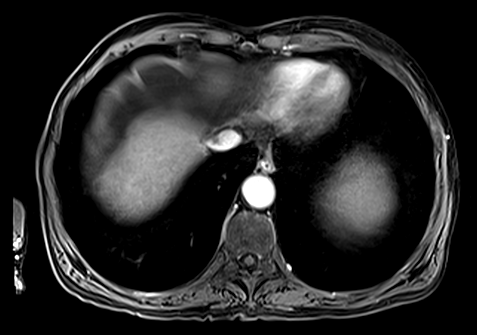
MRI abdomen, liver protocol, T1 fat-sat after contrast, delayed phase, seven axial slices through the liver from superior to inferior.
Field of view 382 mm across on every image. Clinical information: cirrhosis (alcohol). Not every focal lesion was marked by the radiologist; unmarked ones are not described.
(1/7)
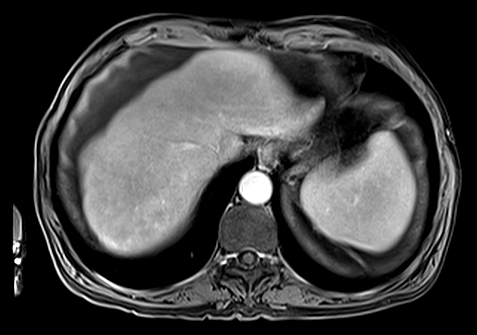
(2/7)
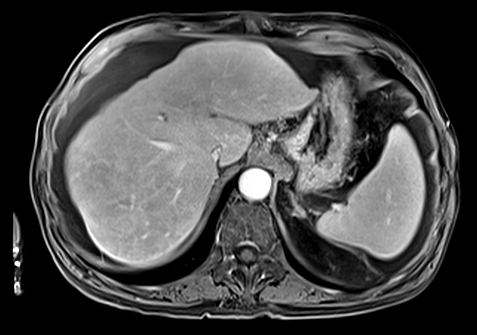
(3/7)
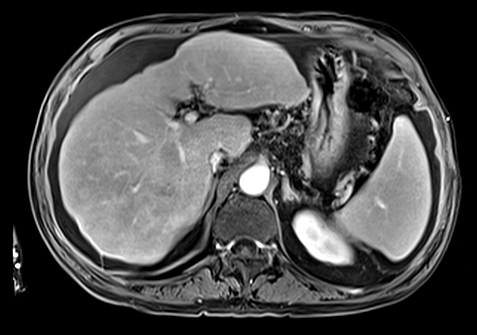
(4/7)
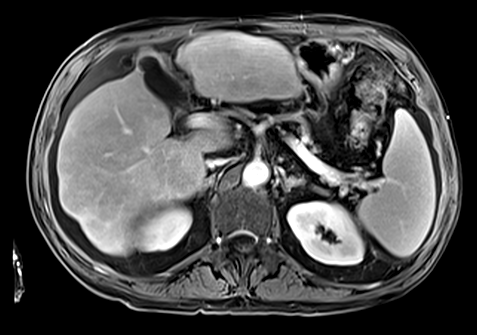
(5/7)
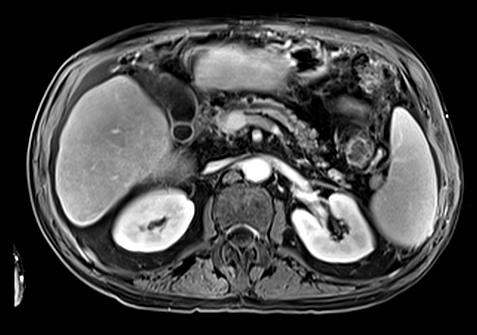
(6/7)
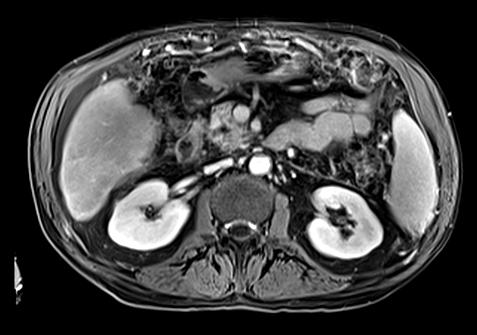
(7/7)
IMPRESSION: No HCC was found on this exam.